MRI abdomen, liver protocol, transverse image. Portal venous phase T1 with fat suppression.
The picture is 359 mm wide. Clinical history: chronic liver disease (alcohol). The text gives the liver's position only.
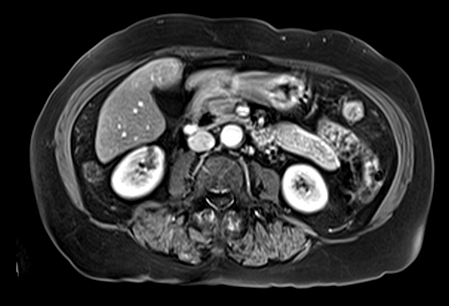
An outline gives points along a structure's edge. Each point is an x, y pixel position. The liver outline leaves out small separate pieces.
The outline of the liver runs through 175,57 178,57 183,61 183,76 173,82 171,87 164,90 157,90 151,86 150,87 150,95 163,120 162,129 153,139 145,144 132,145 123,151 120,151 113,157 111,162 98,162 95,153 95,120 99,113 102,96 136,65 146,63 151,60 173,59. A separate part of the liver in this plane: 220,69 234,69 212,80 202,81 193,87 188,86 191,75 218,71.